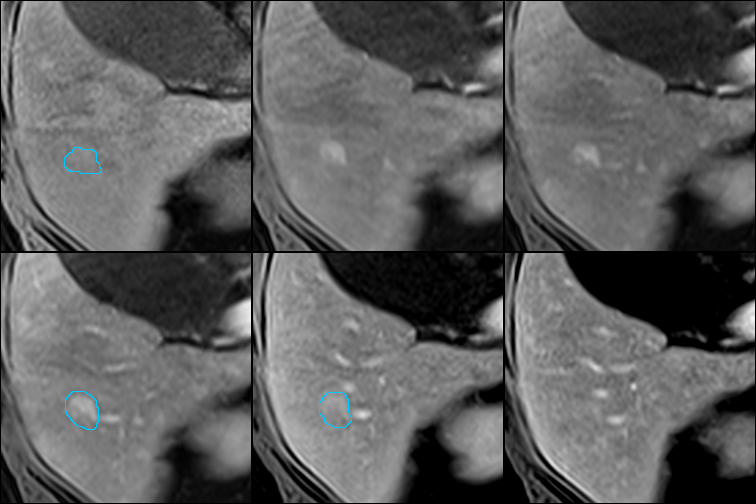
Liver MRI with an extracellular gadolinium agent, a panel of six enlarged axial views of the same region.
Tiles from left to right. Upper row: pre-contrast T1; arterial phase, first of three in one breath-hold; arterial phase, second of three in one breath-hold. Lower row: third of three arterial acquisitions; portal venous phase; delayed phase.
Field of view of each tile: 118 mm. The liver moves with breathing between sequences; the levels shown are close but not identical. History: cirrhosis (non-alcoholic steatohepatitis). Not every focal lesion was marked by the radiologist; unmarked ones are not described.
Description: This image shows a 21 mm nodule in segment 6. It has nearly the same signal as the liver on pre-contrast T1. It shows arterial phase hyperenhancement. It shows no washout in the portal venous phase and has no enhancing capsule. It has no correlate in the delayed phase.
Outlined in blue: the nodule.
Conclusion: 21 mm nodule in segment 6. Major features: arterial phase hyperenhancement. LR-3 (intermediate probability of malignancy). The major features alone would give LR-4; the radiologist chose one step lower. The radiologist's working diagnosis was a dysplastic nodule.